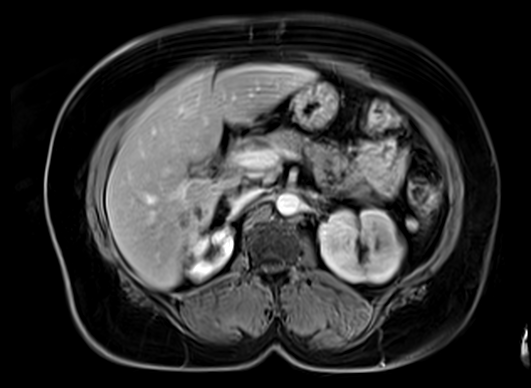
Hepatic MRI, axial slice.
Fat-suppressed T1, delayed phase.
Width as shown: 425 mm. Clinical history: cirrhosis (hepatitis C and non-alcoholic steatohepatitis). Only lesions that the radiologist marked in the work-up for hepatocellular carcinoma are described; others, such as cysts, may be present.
{"findings": "Lesion of 30 mm in segment VII. It is darker than the liver in the delayed phase (washout).",
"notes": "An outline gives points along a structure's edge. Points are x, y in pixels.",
"position": "Outline of the lesion: 193,205 207,205 209,207 209,217 201,229 196,232 188,232 185,231 180,224 180,215 187,208."}